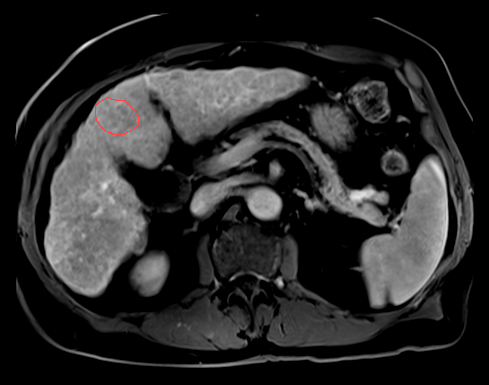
Liver MRI, axial slice.
Fat-suppressed T1, delayed phase.
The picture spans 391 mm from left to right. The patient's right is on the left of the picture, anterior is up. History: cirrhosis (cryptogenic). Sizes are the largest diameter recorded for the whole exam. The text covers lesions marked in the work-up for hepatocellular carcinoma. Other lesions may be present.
Findings: There is a lesion of 45 mm in segment IV. It shows subtle washout in the delayed phase.
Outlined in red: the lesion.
Impression: With all sequences, the radiologist's category is LI-RADS LR-5. Diagnosed as hepatocellular carcinoma on imaging.